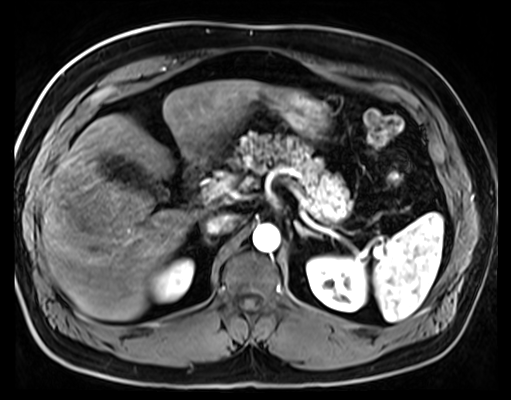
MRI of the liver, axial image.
Fat-suppressed T1, arterial phase.
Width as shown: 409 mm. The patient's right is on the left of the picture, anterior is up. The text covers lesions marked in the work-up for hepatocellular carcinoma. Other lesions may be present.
- Impression: No hepatocellular carcinoma was diagnosed in this patient. No cirrhosis was recorded.
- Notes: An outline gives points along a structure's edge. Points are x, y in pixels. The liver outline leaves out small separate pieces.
Liver outline: 114,115 130,118 155,144 167,150 173,170 169,175 162,177 158,176 121,153 104,152 96,159 96,166 100,175 110,184 139,191 155,201 158,201 152,206 147,214 149,218 159,211 168,209 183,212 202,211 202,213 185,227 179,241 167,252 149,274 145,284 145,301 135,316 105,315 82,307 81,303 66,289 56,274 49,257 47,247 49,200 55,178 85,133 102,119. A separate part of the liver in this plane: 227,82 246,82 253,84 257,88 257,95 246,107 244,114 238,121 208,151 199,157 188,158 179,143 172,125 166,117 165,108 168,99 172,94 186,88 201,84 223,84.